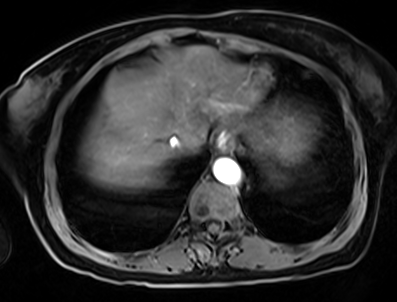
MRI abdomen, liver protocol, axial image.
T1 fat-sat after contrast, arterial phase.
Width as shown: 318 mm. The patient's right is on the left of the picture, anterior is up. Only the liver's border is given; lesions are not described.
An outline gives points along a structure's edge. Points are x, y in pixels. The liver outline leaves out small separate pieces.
The liver's border passes through 193,47 205,47 216,52 221,59 243,67 266,66 269,71 269,80 255,98 253,110 256,114 261,115 276,108 286,108 299,111 304,117 309,117 311,135 303,152 289,162 276,162 261,157 255,153 250,140 241,130 235,130 224,123 223,114 221,113 208,126 203,138 192,149 181,150 182,144 177,135 169,138 169,147 176,154 160,163 157,168 158,181 156,183 124,185 96,177 88,161 88,144 104,107 114,72 127,74 144,71 156,64 165,65 159,57 161,52 175,52.